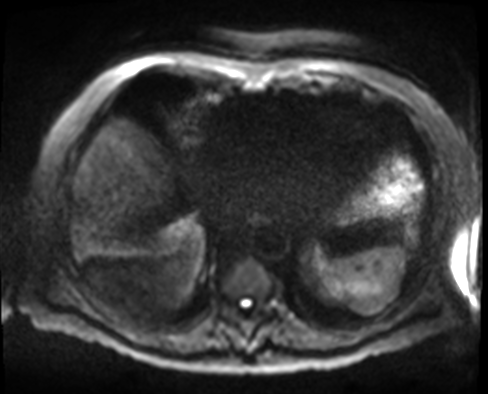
MRI abdomen, liver protocol, DWI at high b-value (b = 800), seven axial slices through the liver from superior to inferior.
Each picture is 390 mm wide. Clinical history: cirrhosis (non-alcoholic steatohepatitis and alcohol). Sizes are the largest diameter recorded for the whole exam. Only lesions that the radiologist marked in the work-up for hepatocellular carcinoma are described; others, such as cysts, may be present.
Image 1
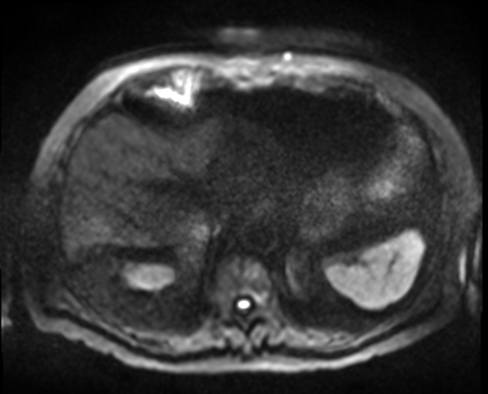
Image 2
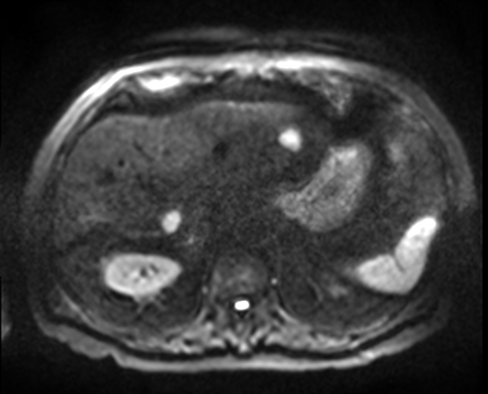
Image 3
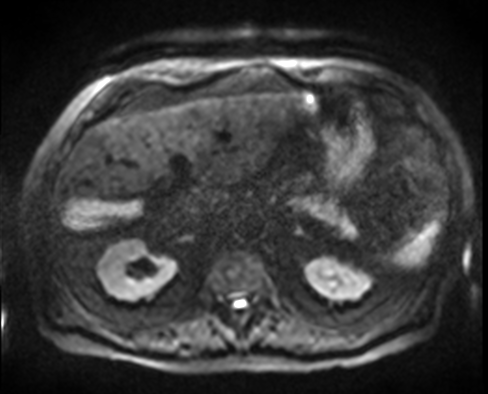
Image 4
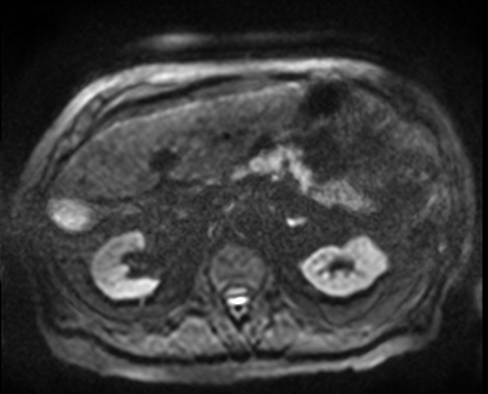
Image 5
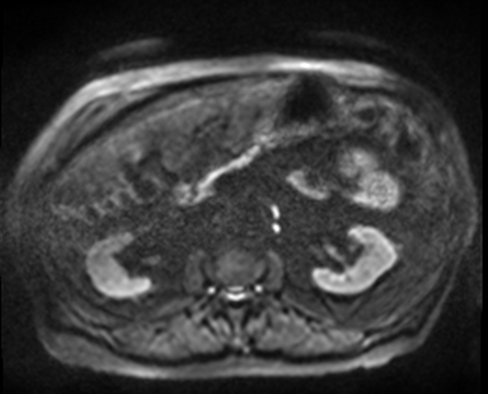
Image 6
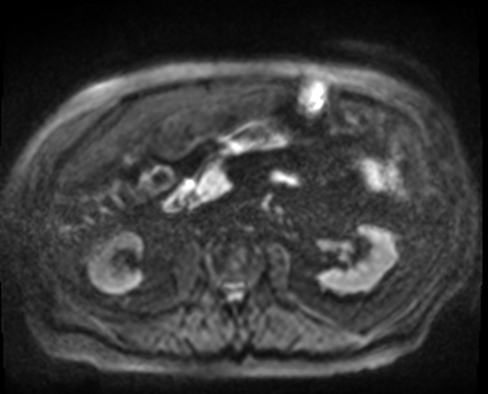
Image 7
Summary: This patient had no HCC.